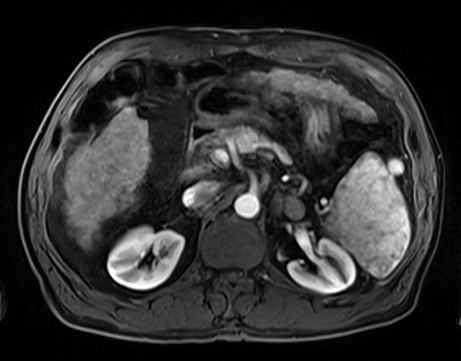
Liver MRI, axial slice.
Fat-suppressed T1, arterial phase.
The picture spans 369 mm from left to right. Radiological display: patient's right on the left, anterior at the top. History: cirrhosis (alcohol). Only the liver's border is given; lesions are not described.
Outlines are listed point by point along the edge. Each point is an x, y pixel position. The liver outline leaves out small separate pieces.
The liver's border passes through (127, 108) (133, 108) (133, 115) (138, 119) (144, 120) (146, 123) (147, 156) (144, 172) (139, 183) (133, 189) (135, 194) (134, 202) (113, 216) (107, 219) (101, 219) (99, 226) (92, 234) (91, 245) (86, 246) (81, 242) (77, 233) (72, 232) (68, 226) (68, 213) (65, 208) (65, 202) (69, 205) (71, 204) (69, 192) (67, 190) (68, 168) (80, 150) (96, 143) (113, 120) (121, 115). Another part of it: (273, 70) (311, 78) (322, 83) (329, 82) (333, 86) (342, 87) (349, 97) (361, 102) (367, 107) (375, 116) (375, 119) (367, 119) (361, 112) (349, 112) (343, 104) (323, 97) (306, 95) (298, 98) (291, 90) (281, 90) (275, 93) (273, 91) (273, 83) (268, 78) (260, 82) (243, 82) (250, 74) (260, 73) (270, 75). Another part of it: (201, 164) (207, 167) (205, 172) (194, 177) (186, 179) (182, 178) (182, 175) (187, 170).